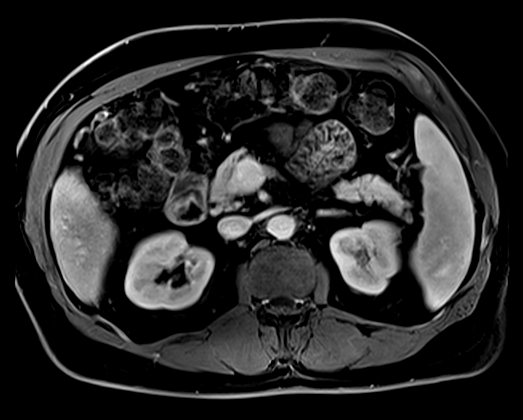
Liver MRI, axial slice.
Portal venous phase T1 with fat suppression.
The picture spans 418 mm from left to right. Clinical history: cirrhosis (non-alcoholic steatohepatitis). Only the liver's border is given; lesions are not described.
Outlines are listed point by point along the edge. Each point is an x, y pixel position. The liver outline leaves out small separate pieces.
The outline of the liver runs through (66, 175) (73, 175) (81, 181) (102, 215) (108, 231) (107, 252) (100, 264) (99, 274) (97, 276) (96, 292) (92, 299) (84, 299) (68, 283) (53, 239) (53, 191) (61, 178).